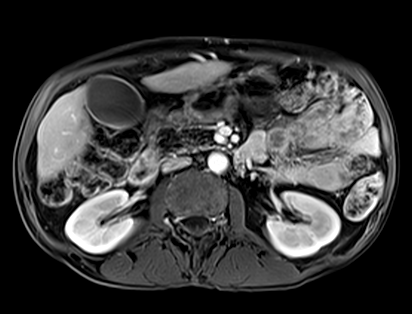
Liver MRI, axial image.
T1 fat-sat after contrast, portal venous phase.
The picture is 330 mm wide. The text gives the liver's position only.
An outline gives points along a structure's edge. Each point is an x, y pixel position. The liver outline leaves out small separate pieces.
Liver outline: 79,87 86,90 86,101 88,103 89,110 89,127 94,138 92,150 86,159 79,165 58,174 50,180 45,180 35,170 35,153 37,151 35,143 37,141 38,125 44,111 56,99 58,99 59,96 68,90 77,89. A separate part of the liver in this plane: 190,63 227,63 230,67 223,74 212,79 200,88 189,89 187,91 164,91 151,85 148,81 153,75 162,74 178,66.